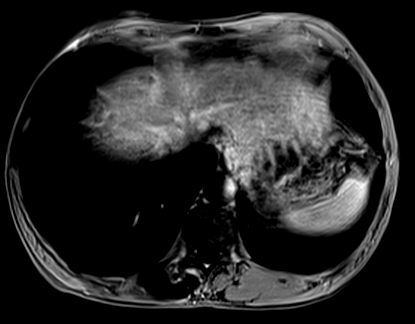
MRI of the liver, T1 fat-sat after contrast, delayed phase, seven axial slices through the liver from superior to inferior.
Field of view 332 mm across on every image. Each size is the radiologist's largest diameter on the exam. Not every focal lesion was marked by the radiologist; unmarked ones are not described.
1.
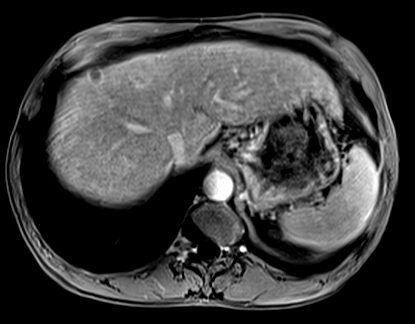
2. A 17 mm segment 8 lesion shows washout in the delayed phase.
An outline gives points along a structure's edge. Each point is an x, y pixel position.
The outline of the lesion in segment 8 runs through 90,68 98,68 103,74 103,82 99,85 95,86 89,79 88,75.
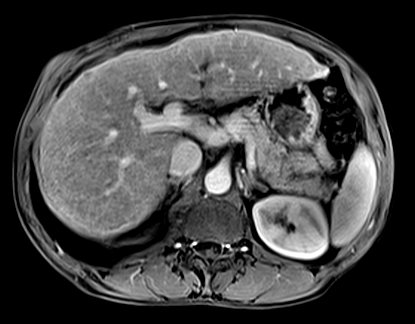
3. A lesion of 11 mm in segment 5 is about isointense to the liver in the delayed phase and has an enhancing capsule. The outline of the 11 mm lesion in segment 5 runs through 84,71 90,72 92,74 92,78 86,80 83,77.
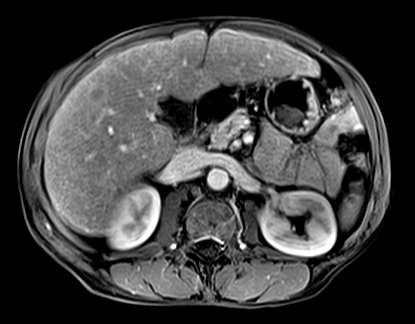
4. A 22 mm segment 5 lesion is partly darker than the liver in the delayed phase (subtle washout) and is bordered by an enhancing capsule. Outline of the 22 mm lesion in segment 5: 96,84 102,84 107,89 107,96 103,105 92,105 86,98 87,91.
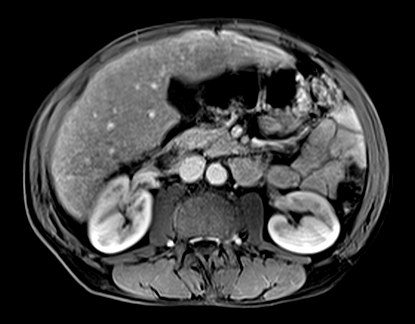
5.
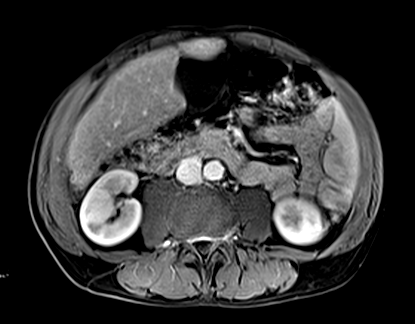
6.
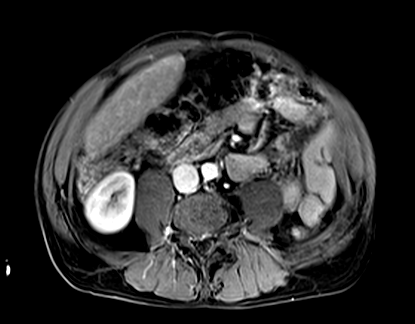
7.
Three lesions marked on this exam: lesion of 22 mm in segment 5, LR-5, biopsy-proven HCC; 11 mm lesion in segment 5, LR-5, HCC by imaging; lesion of 17 mm in segment 8, LR-5, HCC by imaging. Multiple tumors, early stage by the Barcelona criteria. Background: cirrhosis. The radiologist recorded mild cirrhotic distortion.